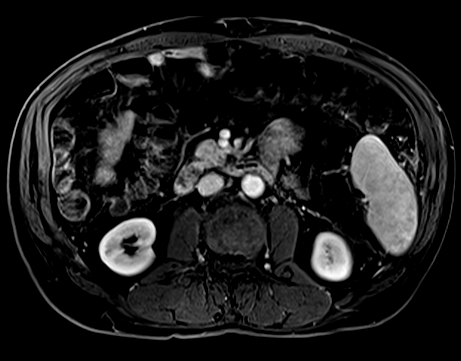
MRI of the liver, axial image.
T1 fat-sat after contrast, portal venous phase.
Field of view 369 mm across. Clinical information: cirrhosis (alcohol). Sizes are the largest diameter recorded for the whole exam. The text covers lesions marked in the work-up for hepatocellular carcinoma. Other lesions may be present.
Description: 23 mm segment 6 observation. It is brighter than the liver in the portal venous phase. This slice passes off its center. An enhancing capsule in the portal venous phase was recorded for this lesion. Washout in the portal venous phase was recorded for this lesion but is not obvious on this image.
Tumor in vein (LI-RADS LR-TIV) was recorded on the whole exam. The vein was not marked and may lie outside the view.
Impression: Recorded diagnosis: HCC.